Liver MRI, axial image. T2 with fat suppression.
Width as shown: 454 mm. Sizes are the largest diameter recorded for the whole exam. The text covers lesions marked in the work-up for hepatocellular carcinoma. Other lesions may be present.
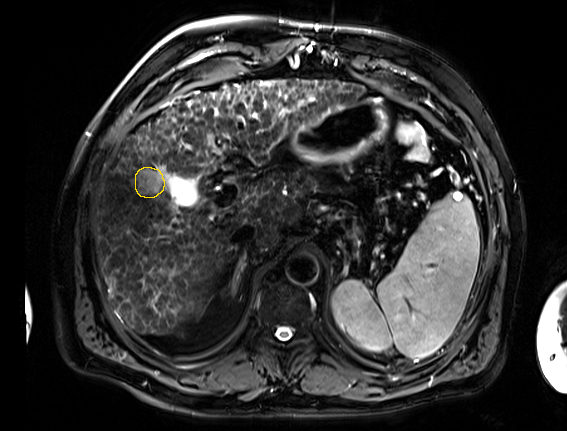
This image shows a 48 mm segment 5 mass. It is slightly brighter than the liver on T2. It is cut away from its widest part here.
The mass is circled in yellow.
With all sequences, the radiologist's category is LI-RADS LR-5. Tissue diagnosis: well differentiated HCC.